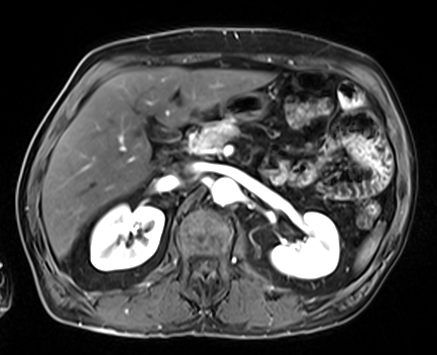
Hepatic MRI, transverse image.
Arterial phase T1 with fat suppression.
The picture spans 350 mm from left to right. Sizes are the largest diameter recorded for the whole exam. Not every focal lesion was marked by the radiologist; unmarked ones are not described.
No HCC was found on this exam. Chronic liver disease without cirrhosis.
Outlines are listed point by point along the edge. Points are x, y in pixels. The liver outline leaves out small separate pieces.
The outline of the liver runs through 160,68 176,68 185,73 194,73 197,71 243,71 265,73 275,76 261,84 221,99 209,108 202,108 199,106 183,120 168,123 156,113 149,113 144,118 140,126 150,150 149,165 144,179 139,185 118,194 92,212 78,230 66,254 60,258 56,253 52,242 51,234 46,223 45,212 46,178 52,157 59,142 74,125 89,102 110,80 133,71.